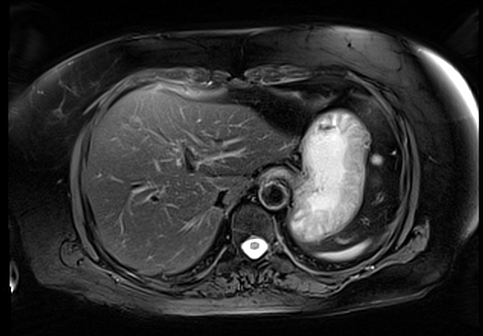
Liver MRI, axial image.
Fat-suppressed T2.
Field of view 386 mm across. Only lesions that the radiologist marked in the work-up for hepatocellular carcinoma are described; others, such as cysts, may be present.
Conclusion: This patient had no HCC. No cirrhosis was recorded.
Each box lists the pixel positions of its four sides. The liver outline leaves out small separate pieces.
The liver lies within left=86, top=90, right=295, bottom=271.